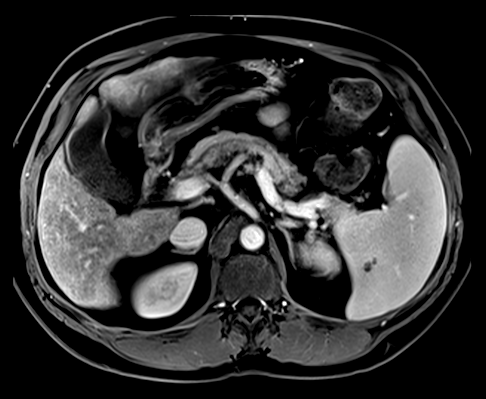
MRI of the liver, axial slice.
Fat-suppressed T1, delayed phase.
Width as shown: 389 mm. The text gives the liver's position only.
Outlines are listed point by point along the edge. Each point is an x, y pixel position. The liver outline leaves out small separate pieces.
Liver outline: 69,137 68,163 70,165 70,172 74,181 86,193 95,197 105,206 108,206 117,212 137,212 139,209 143,208 166,208 173,205 177,205 178,208 177,218 174,225 163,242 155,250 140,254 122,254 114,262 114,283 116,285 117,292 122,299 122,306 120,308 104,308 102,306 86,305 79,302 62,287 50,269 50,266 43,259 35,246 35,202 40,188 43,185 47,171. A separate part of the liver in this plane: 199,53 212,53 211,64 203,69 185,70 174,75 170,75 160,85 157,92 142,112 132,116 115,113 107,109 102,101 101,108 94,117 81,124 71,135 71,132 77,122 78,113 83,107 84,100 89,96 94,96 101,102 102,101 102,97 98,91 98,86 99,83 105,79 139,73 151,68 159,62 167,61 170,58 175,58 181,55 197,55.